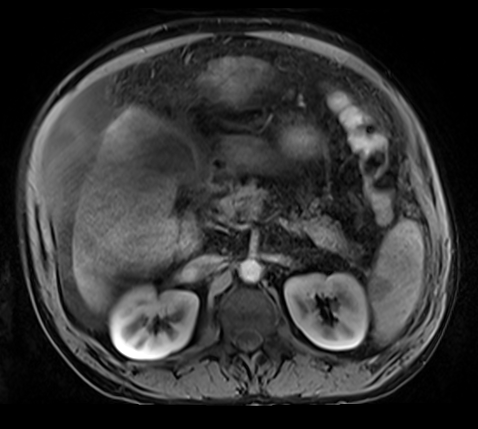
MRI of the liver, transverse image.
T1 fat-sat after contrast, arterial phase.
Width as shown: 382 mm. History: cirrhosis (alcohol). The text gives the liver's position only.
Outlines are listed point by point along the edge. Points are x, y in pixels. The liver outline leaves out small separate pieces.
The outline of the liver runs through (132, 109) (140, 110) (156, 126) (143, 134) (132, 146) (132, 164) (125, 191) (125, 203) (127, 205) (135, 202) (146, 192) (156, 186) (168, 186) (170, 188) (169, 198) (165, 210) (161, 215) (161, 219) (166, 222) (178, 223) (178, 228) (174, 238) (174, 241) (177, 243) (182, 237) (184, 227) (189, 217) (191, 245) (183, 252) (178, 248) (175, 249) (169, 258) (151, 266) (135, 266) (131, 264) (116, 264) (112, 266) (107, 272) (107, 279) (111, 292) (106, 300) (106, 311) (97, 311) (93, 310) (87, 304) (78, 278) (75, 264) (76, 233) (81, 212) (85, 207) (90, 179) (99, 164) (108, 133) (113, 124). Another part of it: (230, 60) (251, 61) (262, 65) (266, 70) (264, 76) (242, 102) (234, 102) (225, 86) (220, 82) (211, 79) (201, 79) (215, 65).